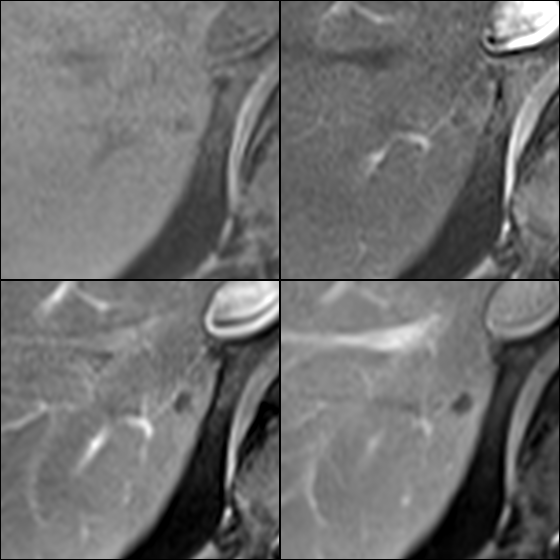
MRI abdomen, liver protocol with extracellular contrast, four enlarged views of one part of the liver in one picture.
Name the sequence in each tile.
Tiles from left to right. Upper row: pre-contrast T1; arterial phase. Lower row: portal venous phase; delayed phase.
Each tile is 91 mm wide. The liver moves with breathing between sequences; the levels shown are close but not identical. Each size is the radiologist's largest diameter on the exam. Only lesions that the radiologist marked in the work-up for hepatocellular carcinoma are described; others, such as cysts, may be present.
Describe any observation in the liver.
A 12 mm lesion in segment 6 is seen. It is visible on pre-contrast T1. It has nearly the same signal as the liver in the arterial phase. It shows washout in the portal venous phase and has an enhancing capsule. It shows washout in the delayed phase. The radiologist also recorded arterial phase hyperenhancement, which is hard to see on these views.
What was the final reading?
Lesion of 12 mm in segment 6. Major features: arterial phase hyperenhancement, washout and an enhancing capsule. Also recorded: fat in the lesion. LI-RADS LR-5. Diagnosed as hepatocellular carcinoma on imaging.